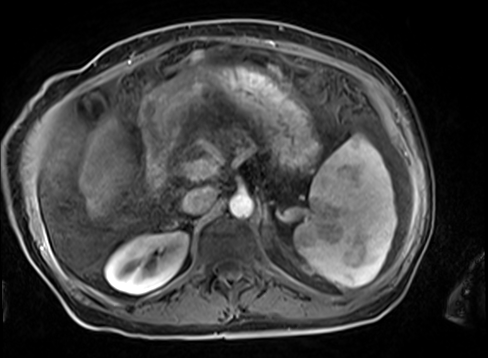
MRI abdomen, liver protocol, axial slice.
Arterial phase T1 with fat suppression.
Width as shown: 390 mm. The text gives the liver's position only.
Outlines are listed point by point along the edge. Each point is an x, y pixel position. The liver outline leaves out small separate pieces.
The liver's border passes through (116, 112) (120, 114) (125, 129) (135, 149) (137, 182) (133, 191) (120, 199) (116, 204) (103, 212) (95, 212) (84, 203) (81, 197) (80, 159) (84, 145) (94, 129).